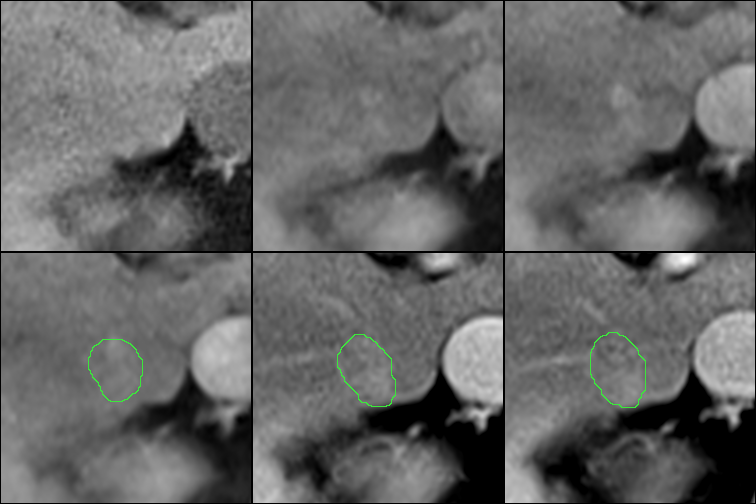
MRI abdomen, liver protocol with an extracellular gadolinium agent, a panel of six enlarged axial views of the same region.
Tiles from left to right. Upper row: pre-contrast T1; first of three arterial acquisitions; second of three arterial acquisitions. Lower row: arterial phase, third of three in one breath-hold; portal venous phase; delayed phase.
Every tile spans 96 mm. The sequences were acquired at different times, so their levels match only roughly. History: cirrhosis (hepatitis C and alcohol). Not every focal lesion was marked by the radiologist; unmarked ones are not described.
Reading: A 32 mm lesion in segment 6 is seen. It shows arterial phase hyperenhancement. It shows no washout in the portal venous phase and has a non-enhancing capsule. It has nearly the same signal as the liver in the delayed phase. It cannot be told from the liver on pre-contrast T1. The radiologist also recorded an enhancing capsule in the delayed phase. Washout in the delayed phase was recorded for this lesion and is subtle at most on these views.
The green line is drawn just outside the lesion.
Summary: Lesion of 32 mm in segment 6. Major features: arterial phase hyperenhancement, washout and an enhancing capsule. LI-RADS LR-5. Diagnosed as hepatocellular carcinoma on imaging.